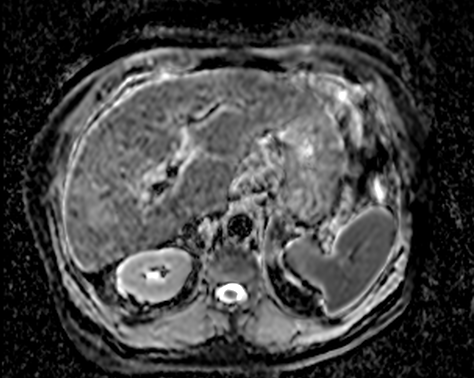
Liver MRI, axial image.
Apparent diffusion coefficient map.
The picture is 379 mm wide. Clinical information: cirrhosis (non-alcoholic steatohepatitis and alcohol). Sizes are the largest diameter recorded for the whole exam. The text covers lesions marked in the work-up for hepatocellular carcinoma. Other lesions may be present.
There is an observation of 6.3 cm in segments 5, 6, 7 and 8. It can be seen on the ADC map. This slice passes off its center.
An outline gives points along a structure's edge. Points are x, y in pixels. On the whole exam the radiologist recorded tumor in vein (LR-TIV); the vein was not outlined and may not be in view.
Outline of the observation: 76,188 87,193 95,193 99,201 110,201 117,217 117,223 112,229 96,231 89,225 74,225 69,221 68,210. Tissue diagnosis: HCC.